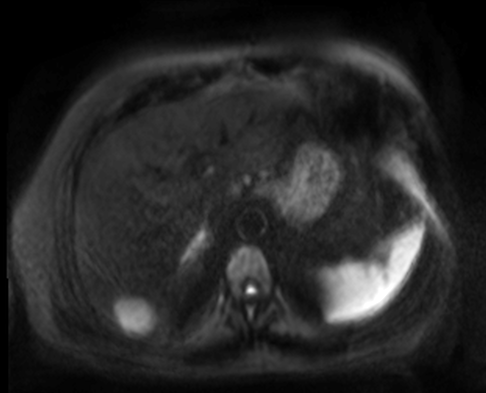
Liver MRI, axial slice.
DWI at high b-value (b = 600 s/mm²).
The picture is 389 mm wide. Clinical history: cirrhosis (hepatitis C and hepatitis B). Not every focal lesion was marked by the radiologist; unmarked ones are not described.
FINDINGS: 5.0 cm observation in segments 6 and 7. It is markedly hyperintense on high b-value diffusion. A 1.4 cm segment 1 observation is seen. It is brighter than the liver on high b-value diffusion.